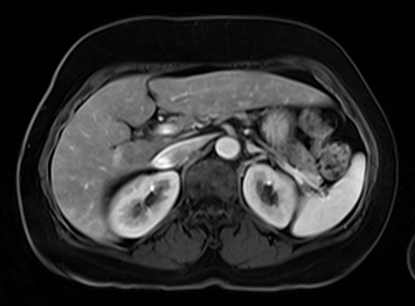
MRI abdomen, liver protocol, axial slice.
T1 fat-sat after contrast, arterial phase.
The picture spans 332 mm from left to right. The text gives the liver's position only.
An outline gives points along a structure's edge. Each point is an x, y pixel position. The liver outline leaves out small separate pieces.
The liver's border passes through 138,78 146,78 142,81 142,94 145,99 152,104 152,112 140,122 118,117 115,121 126,127 128,136 111,142 108,147 112,150 126,143 146,142 150,144 159,139 160,143 144,162 114,176 105,185 101,194 100,211 106,232 102,237 97,239 78,226 61,207 55,194 55,188 52,180 55,156 62,137 81,108 93,96 112,83. Another part of it: 226,73 247,73 256,76 273,76 280,79 286,79 307,85 314,90 320,91 327,96 327,99 317,102 272,102 220,113 205,113 181,108 168,108 160,105 160,96 154,91 151,85 151,83 183,81 187,78 196,76.